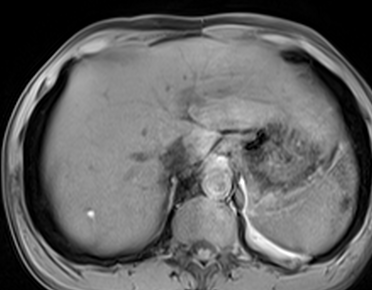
MRI of the liver with extracellular contrast, six matched axial images.
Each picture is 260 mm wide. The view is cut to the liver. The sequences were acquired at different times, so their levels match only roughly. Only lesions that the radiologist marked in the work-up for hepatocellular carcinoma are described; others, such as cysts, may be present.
1. Unenhanced T1 fat-sat. A 1.0 cm segment 7 lesion has high signal on pre-contrast T1.
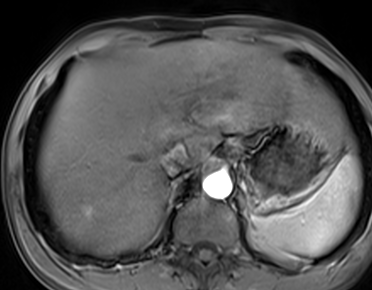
2. Fat-suppressed T1, arterial phase. The lesion in segment 7 is hyperintense in the arterial phase.
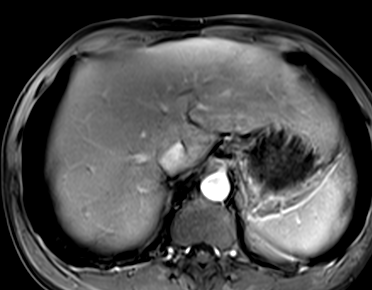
3. T1 fat-sat after contrast, portal venous phase. The lesion in segment 7 is about isointense to the liver in the portal venous phase and shows no capsule.
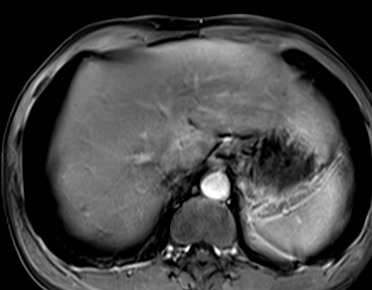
4. Delayed phase T1 with fat suppression. The lesion in segment 7 washes out in the delayed phase.
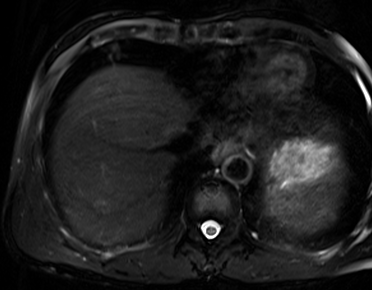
5. T2 with fat suppression. The lesion in segment 7 can be seen on T2.
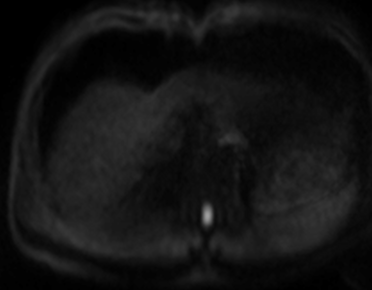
6. DWI at high b-value, b600. The lesion in segment 7 is not visible on high b-value diffusion.
IMPRESSION: 1.0 cm segment 7 lesion. Major LI-RADS features recorded: arterial phase hyperenhancement and washout. Further features on the exam: blood products in the lesion. LI-RADS category LR-5 (definitely HCC). Diagnosed as hepatocellular carcinoma on imaging. Also in view: a 1.8 cm lesion in segment 2 (LR-5, HCC by imaging).